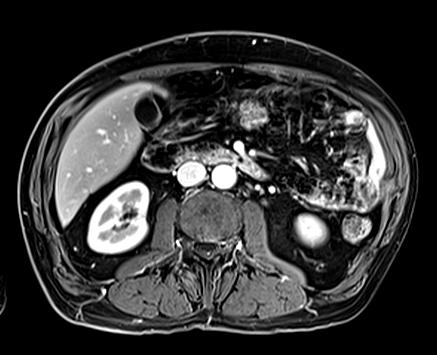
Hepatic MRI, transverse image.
T1 fat-sat after contrast, portal venous phase.
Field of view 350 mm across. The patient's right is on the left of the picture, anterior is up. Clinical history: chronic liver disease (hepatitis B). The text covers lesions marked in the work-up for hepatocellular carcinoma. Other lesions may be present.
Impression: No hepatocellular carcinoma was diagnosed in this patient.
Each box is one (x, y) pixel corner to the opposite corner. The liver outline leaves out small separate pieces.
Bounding box of the liver: (56, 84) to (150, 224).